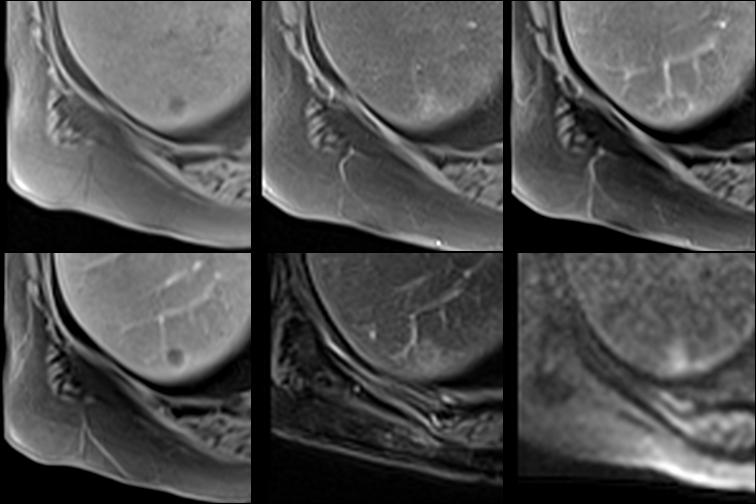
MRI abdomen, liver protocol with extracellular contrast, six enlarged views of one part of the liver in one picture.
Tiles from left to right. Upper row: pre-contrast T1; arterial phase; portal venous phase. Lower row: delayed phase; fat-suppressed T2; high-b DWI.
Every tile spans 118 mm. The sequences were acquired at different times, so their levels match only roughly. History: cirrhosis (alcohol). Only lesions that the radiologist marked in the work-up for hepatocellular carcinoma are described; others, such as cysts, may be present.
- Findings: There is a 16 mm lesion in segment 7. It is visible on pre-contrast T1. It is hyperenhancing in the arterial phase. It has nearly the same signal as the liver in the portal venous phase and is bordered by an enhancing capsule. It shows washout in the delayed phase. It is brighter than the liver on T2. It is brighter than the liver on high b-value diffusion.
- Impression: 16 mm segment 7 lesion. Also recorded: fat in the lesion. LI-RADS category LR-5 (definitely HCC). HCC by imaging criteria.